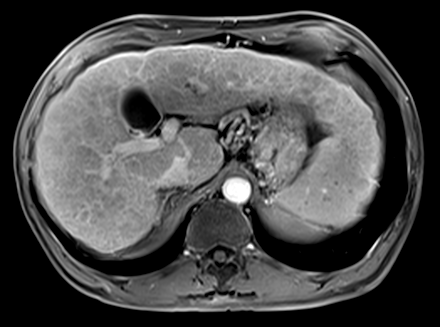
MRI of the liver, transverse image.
Fat-suppressed T1, delayed phase.
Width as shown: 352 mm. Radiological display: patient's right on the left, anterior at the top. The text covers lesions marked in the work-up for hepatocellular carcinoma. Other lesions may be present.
This image shows a 15 mm segment VII observation. It shows washout in the delayed phase and is bordered by an enhancing capsule.
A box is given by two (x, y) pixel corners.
The observation lies within (77, 208)-(90, 222). With all sequences, the radiologist's category is LI-RADS LR-5. HCC by imaging criteria.